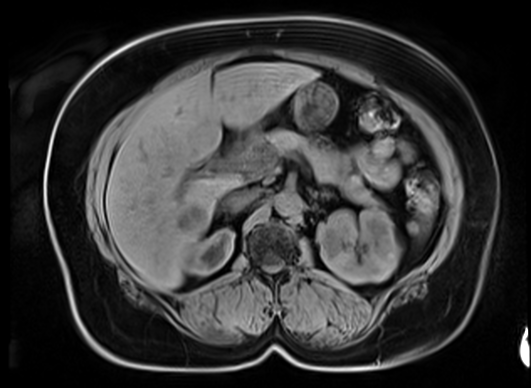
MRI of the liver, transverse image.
Unenhanced T1 fat-sat.
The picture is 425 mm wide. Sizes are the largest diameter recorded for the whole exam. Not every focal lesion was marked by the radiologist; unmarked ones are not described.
This image shows a lesion of 3.0 cm in segment VII. It is darker than the liver on pre-contrast T1.
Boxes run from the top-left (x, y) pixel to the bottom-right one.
Position of the lesion: (180, 208) to (209, 238). With all sequences, the radiologist's category is LR-5 (definitely HCC). Tissue diagnosis: well differentiated HCC.